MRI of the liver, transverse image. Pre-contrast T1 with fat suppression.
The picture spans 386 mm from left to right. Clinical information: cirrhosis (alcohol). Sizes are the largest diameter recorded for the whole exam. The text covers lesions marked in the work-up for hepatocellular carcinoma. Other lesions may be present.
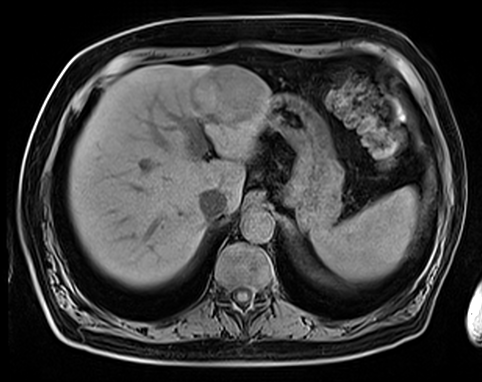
Mass of 62 mm in segments 2 and 3. It is hypointense on pre-contrast T1.
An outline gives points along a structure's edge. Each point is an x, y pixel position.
The outline of the mass runs through (222, 64) (236, 64) (258, 75) (267, 92) (268, 104) (262, 110) (242, 120) (214, 120) (203, 116) (193, 104) (194, 82) (208, 69). With all sequences, the radiologist's category is LI-RADS category LR-5 (definitely HCC). Diagnosed as hepatocellular carcinoma on imaging.